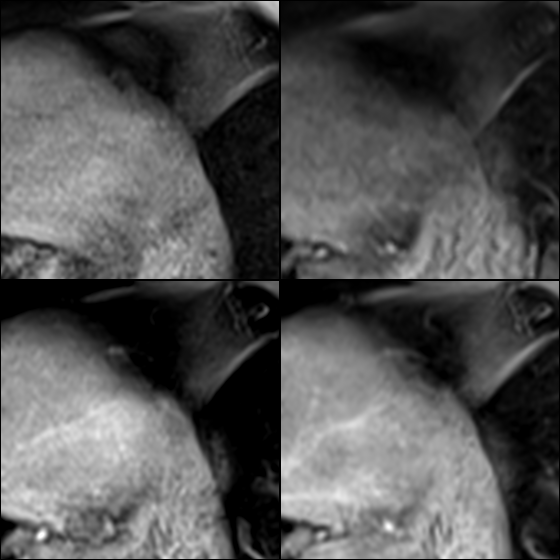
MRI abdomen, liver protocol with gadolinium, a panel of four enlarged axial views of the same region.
Tiles from left to right. Upper row: pre-contrast T1; arterial phase. Lower row: portal venous phase; delayed phase.
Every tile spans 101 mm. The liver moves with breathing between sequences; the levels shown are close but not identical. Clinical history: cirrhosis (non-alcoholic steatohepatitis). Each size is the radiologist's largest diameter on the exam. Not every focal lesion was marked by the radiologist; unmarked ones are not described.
Summary: No hepatocellular carcinoma was diagnosed in this patient.